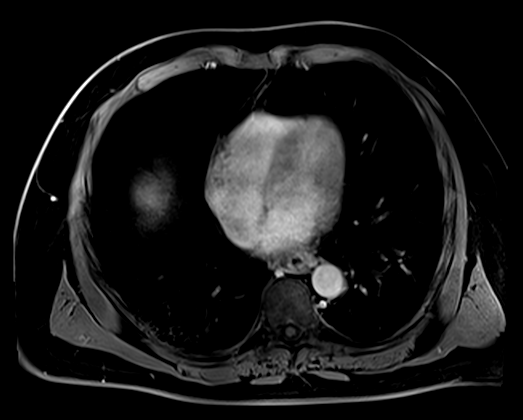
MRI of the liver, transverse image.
Portal venous phase T1 with fat suppression.
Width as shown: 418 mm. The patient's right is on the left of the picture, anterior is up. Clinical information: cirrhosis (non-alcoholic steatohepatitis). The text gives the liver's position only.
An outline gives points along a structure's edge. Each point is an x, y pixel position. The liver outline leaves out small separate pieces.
The liver's border passes through (151, 178) (163, 178) (164, 188) (163, 205) (161, 209) (158, 212) (149, 215) (141, 207) (138, 201) (137, 186) (141, 180) (149, 180).